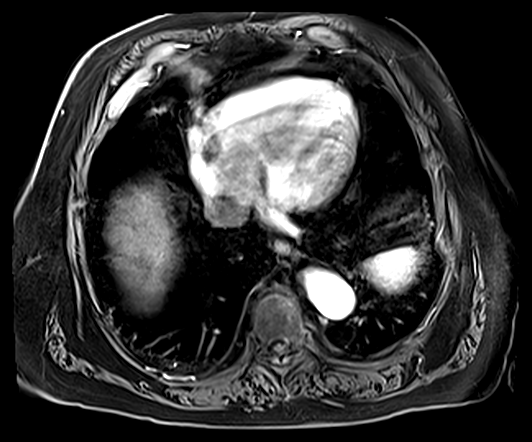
MRI abdomen, liver protocol, portal venous phase T1 with fat suppression, seven axial slices through the liver from superior to inferior.
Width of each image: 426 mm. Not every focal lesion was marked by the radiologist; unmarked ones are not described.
(1/7)
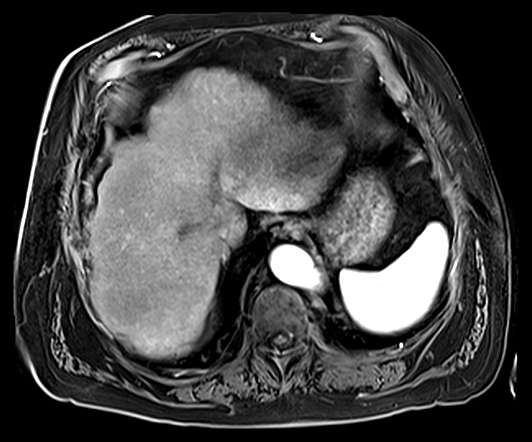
(2/7)
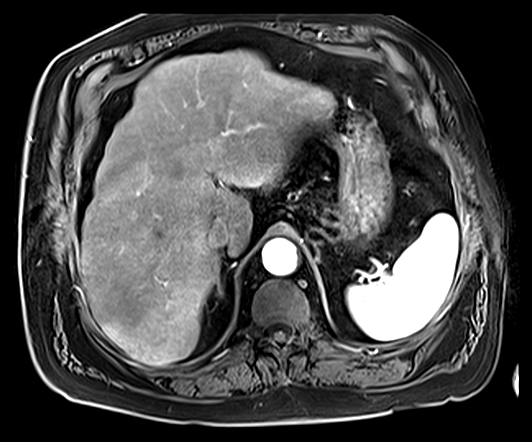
(3/7)
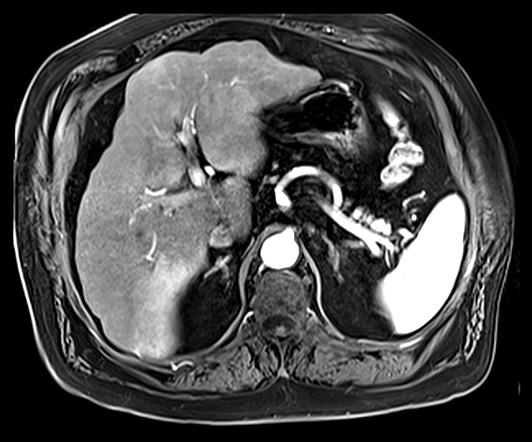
(4/7)
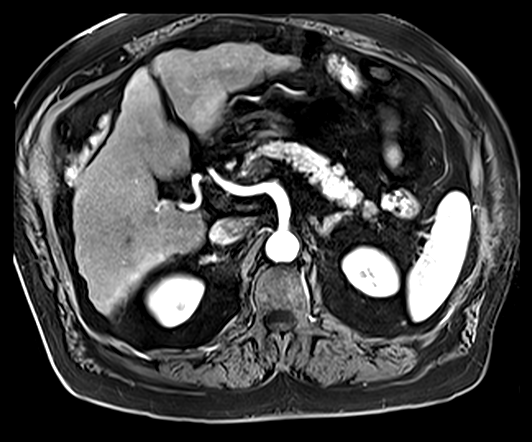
(5/7)
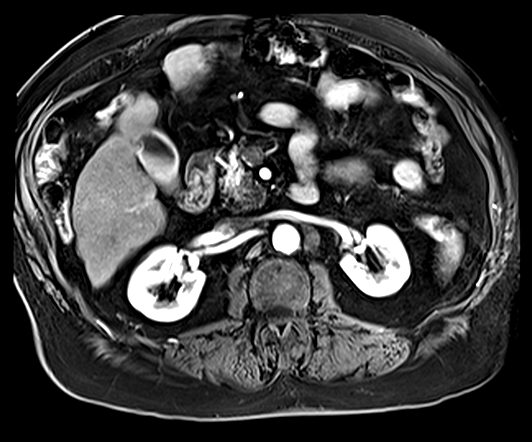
(6/7)
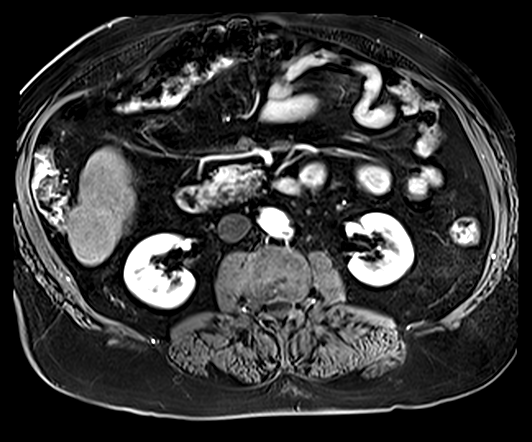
(7/7)
Summary: No hepatocellular carcinoma was diagnosed in this patient. Known cirrhosis.